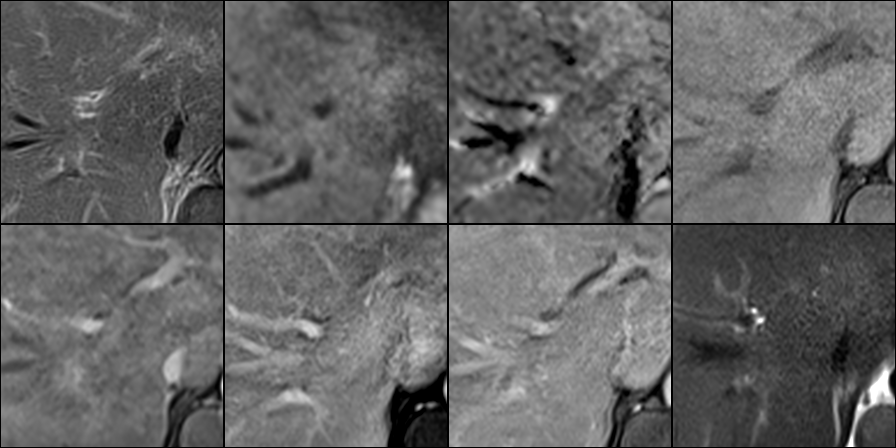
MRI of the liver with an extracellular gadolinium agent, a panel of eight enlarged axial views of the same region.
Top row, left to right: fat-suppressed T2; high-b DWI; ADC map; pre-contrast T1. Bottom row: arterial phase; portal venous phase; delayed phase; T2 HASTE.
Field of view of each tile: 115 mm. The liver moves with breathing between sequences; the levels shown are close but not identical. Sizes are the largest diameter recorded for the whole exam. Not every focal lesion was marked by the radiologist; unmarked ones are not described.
Conclusion: No HCC was found on this exam. Known cirrhosis.